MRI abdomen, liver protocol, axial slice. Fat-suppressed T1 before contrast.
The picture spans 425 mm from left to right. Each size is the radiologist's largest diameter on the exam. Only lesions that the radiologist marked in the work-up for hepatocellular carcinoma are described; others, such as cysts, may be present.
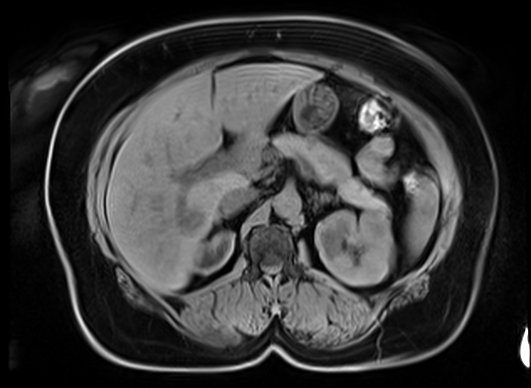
Description: There is a 30 mm segment VII mass. It has low signal on pre-contrast T1. It is cut away from its widest part here.
Impression: With all sequences, the radiologist's category is LR-5, definitely HCC. Biopsy: well differentiated hepatocellular carcinoma.